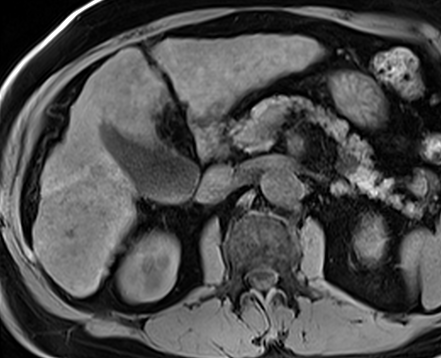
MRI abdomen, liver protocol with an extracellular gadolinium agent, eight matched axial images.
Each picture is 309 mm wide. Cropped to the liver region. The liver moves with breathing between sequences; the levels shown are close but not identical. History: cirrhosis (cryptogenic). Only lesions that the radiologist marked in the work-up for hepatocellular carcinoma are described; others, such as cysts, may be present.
Image 1 of 8: Unenhanced T1 fat-sat. The 45 mm lesion in segment 4 has no correlate on pre-contrast T1.
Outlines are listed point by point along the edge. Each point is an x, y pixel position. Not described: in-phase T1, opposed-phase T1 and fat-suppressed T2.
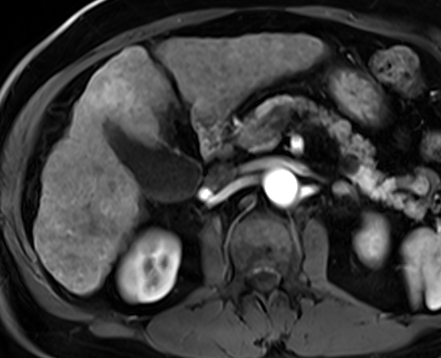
Image 2 of 8: T1 fat-sat after contrast, arterial phase. The lesion enhances more than the liver in the arterial phase. Outline of the lesion: 101,76 112,76 124,80 134,87 133,104 129,110 111,108 105,105 96,105 88,98 88,89 91,83.
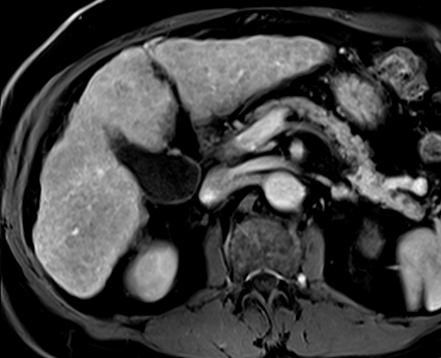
Image 3 of 8: Portal venous phase T1 with fat suppression. The lesion is about isointense to the liver in the portal venous phase and has no enhancing capsule. Outline of the lesion: 103,75 113,77 123,82 130,82 139,96 140,112 138,115 134,118 115,117 104,113 97,106 92,88 96,80.
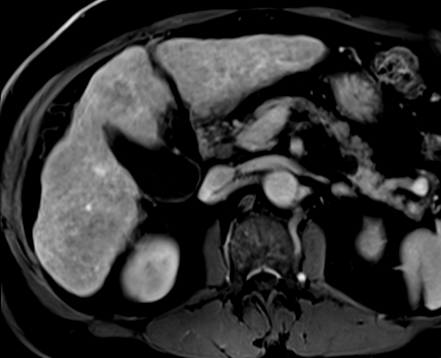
Image 4 of 8: Delayed phase T1 with fat suppression. The lesion is partly darker than the liver in the delayed phase (subtle washout). The outline of the lesion runs through 120,77 127,77 132,81 139,98 140,108 134,118 110,117 94,105 90,96 90,89 94,82.
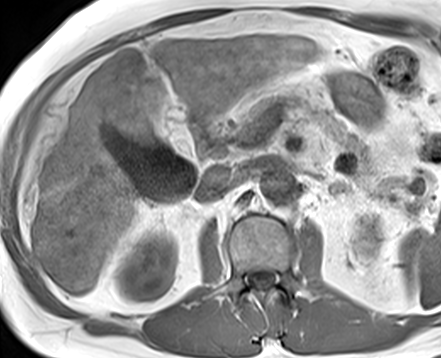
Image 5 of 8: T1 in-phase.
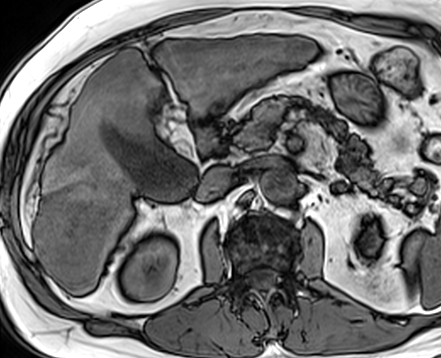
Image 6 of 8: T1 out-of-phase.
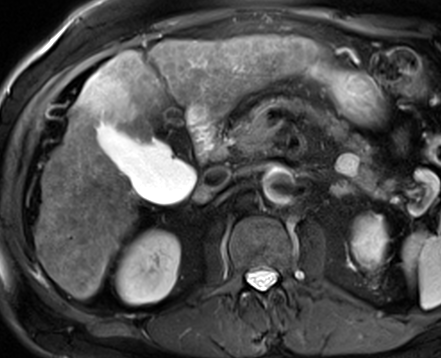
Image 7 of 8: T2 fat-sat.
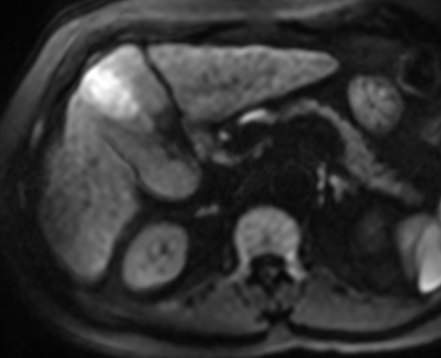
Image 8 of 8: DWI at high b-value (b = 800). The lesion has high signal on high b-value diffusion. Outline of the lesion: 98,69 112,71 122,81 124,88 136,105 136,112 133,117 118,119 105,115 93,101 85,79 91,71.
- Impression: 45 mm lesion in segment 4. Major features: arterial phase hyperenhancement and washout. LI-RADS category LR-5 (definitely HCC). HCC by imaging criteria.